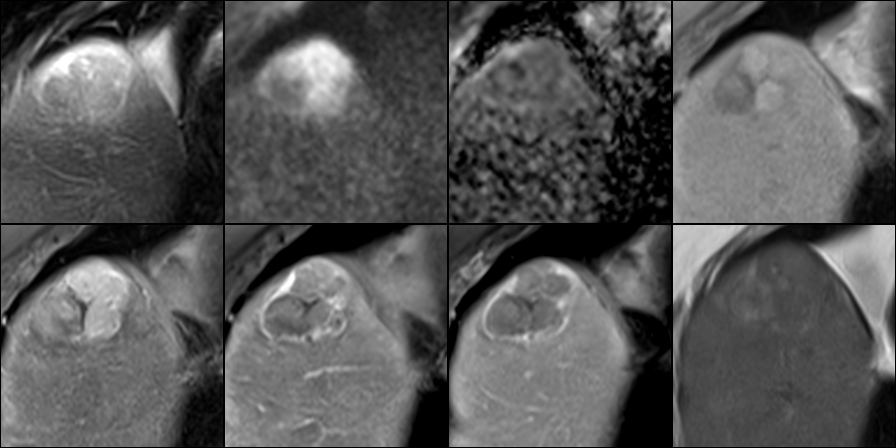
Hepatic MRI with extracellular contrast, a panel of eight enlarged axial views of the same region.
Tiles from left to right. Upper row: fat-suppressed T2; high-b DWI; ADC map; pre-contrast T1. Lower row: arterial phase; portal venous phase; delayed phase; T2 HASTE.
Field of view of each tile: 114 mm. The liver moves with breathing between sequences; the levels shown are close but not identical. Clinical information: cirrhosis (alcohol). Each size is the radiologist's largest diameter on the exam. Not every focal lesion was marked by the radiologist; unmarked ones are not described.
There is a 57 mm segment 8 observation. It is brighter than the liver on T2. It is hyperintense on high b-value diffusion. It can be seen on the ADC map. It has nearly the same signal as the liver on pre-contrast T1. It is hyperenhancing in the arterial phase. It shows subtle washout in the portal venous phase and has an enhancing capsule. It washes out in the delayed phase.
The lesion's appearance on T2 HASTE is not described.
Also recorded: mosaic architecture and fat in the lesion. LI-RADS category LR-5 (definitely HCC). HCC by imaging criteria.